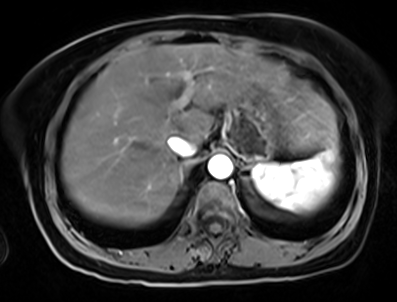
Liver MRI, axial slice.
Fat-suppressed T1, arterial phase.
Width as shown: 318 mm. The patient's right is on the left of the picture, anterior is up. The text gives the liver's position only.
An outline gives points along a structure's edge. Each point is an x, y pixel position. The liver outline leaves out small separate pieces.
The outline of the liver runs through 187,46 221,46 239,49 252,56 264,58 281,68 282,66 289,78 297,83 304,83 309,92 318,96 327,105 332,113 335,125 334,143 317,149 293,150 283,140 281,124 276,113 258,97 234,97 214,109 206,108 194,101 196,83 194,77 185,72 174,91 173,100 167,108 168,113 175,117 193,109 213,118 200,141 179,132 171,133 165,139 164,145 175,157 177,166 177,185 169,201 151,218 134,222 114,220 92,212 72,192 66,178 65,168 66,148 87,99 101,78 123,57 144,50 176,49.